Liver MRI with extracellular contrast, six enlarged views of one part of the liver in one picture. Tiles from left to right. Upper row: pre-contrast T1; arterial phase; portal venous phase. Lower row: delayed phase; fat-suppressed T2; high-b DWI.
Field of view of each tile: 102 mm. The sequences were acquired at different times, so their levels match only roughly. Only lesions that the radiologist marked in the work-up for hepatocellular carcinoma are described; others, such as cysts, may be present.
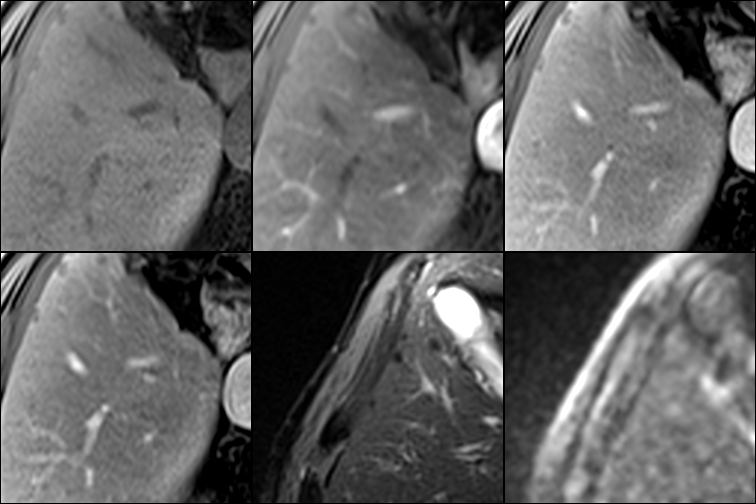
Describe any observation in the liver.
No HCC was found on this exam. No cirrhosis was recorded.